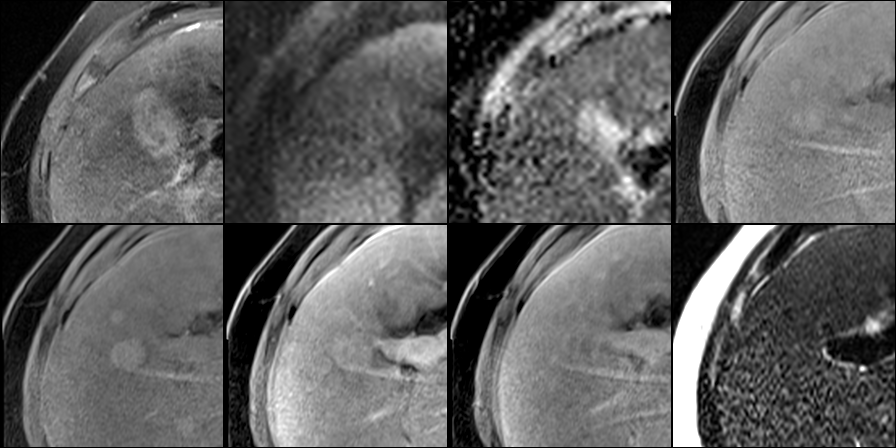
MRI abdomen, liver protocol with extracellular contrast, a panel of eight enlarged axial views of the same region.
Tiles from left to right. Upper row: fat-suppressed T2; high-b DWI; ADC map; pre-contrast T1. Lower row: arterial phase; portal venous phase; delayed phase; T2 HASTE.
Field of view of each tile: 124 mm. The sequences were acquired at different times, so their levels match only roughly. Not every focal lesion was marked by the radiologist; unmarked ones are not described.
Reading: This image shows a segment V observation. It has nearly the same signal as the liver on pre-contrast T1. It enhances slightly more than the liver in the arterial phase. It cannot be told from the liver on T2, on high b-value diffusion, in the portal venous phase or in the delayed phase.
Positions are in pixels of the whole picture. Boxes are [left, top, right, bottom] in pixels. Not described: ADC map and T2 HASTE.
Position of the observation in segment V on the arterial phase tile: [111, 306, 126, 324].
Impression: Segment V observation. Major LI-RADS features recorded: arterial phase hyperenhancement. LI-RADS LR-3. The radiologist's working diagnosis was a dysplastic nodule. Also in view: a segment VIII observation (LR-5, HCC by imaging). A further 11 mm observation in segment VI is also in view (LR-3, presumed dysplastic nodule).